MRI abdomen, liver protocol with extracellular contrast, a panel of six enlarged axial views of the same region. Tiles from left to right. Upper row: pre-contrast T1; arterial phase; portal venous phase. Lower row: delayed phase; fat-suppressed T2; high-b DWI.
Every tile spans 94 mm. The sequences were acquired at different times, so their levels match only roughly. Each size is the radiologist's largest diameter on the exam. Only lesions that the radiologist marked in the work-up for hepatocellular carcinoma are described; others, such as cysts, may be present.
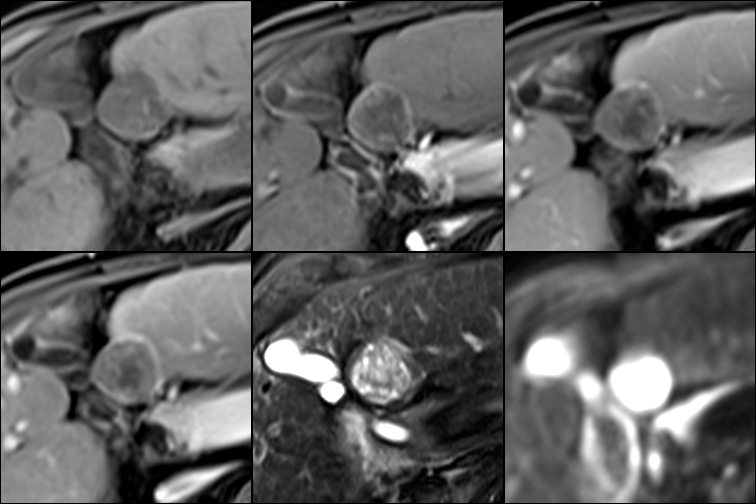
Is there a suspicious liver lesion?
This image shows a 26 mm segment 3 lesion. It is hypointense on pre-contrast T1. It is darker than the liver in the arterial phase. It washes out in the portal venous phase. It washes out in the delayed phase. It is hyperintense on T2. An enhancing capsule was recorded for this lesion. Arterial phase hyperenhancement was recorded for this lesion but is not obvious on these views.
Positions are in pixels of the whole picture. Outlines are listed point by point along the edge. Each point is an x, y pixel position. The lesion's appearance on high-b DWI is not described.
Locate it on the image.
Outline of the lesion on the fat-suppressed T2 tile: 373,335 388,337 405,349 410,357 413,386 405,396 395,401 367,399 349,386 347,359 356,347. Outline of the lesion on the portal venous phase tile: 623,84 646,87 666,110 669,133 663,146 655,150 627,150 607,140 597,126 597,113 603,101.
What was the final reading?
Lesion of 26 mm in segment 3. Major LI-RADS features recorded: arterial phase hyperenhancement, washout and an enhancing capsule. LI-RADS category LR-5 (definitely HCC). Tissue diagnosis: poorly differentiated HCC.